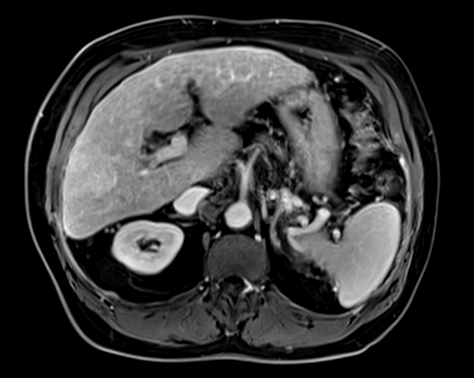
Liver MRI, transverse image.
Fat-suppressed T1, delayed phase.
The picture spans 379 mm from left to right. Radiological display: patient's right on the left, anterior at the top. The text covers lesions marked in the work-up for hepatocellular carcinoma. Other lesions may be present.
Findings: There is a lesion of 63 mm in segments V, VI, VII and VIII. It remains hyperintense to the liver in the delayed phase without washout and shows no capsule.
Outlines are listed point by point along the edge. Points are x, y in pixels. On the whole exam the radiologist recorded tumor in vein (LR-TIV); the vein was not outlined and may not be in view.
The outline of the lesion runs through 84,135 99,151 110,159 113,165 114,184 99,198 74,196 66,201 66,175 74,151.
Conclusion: Biopsy: hepatocellular carcinoma.